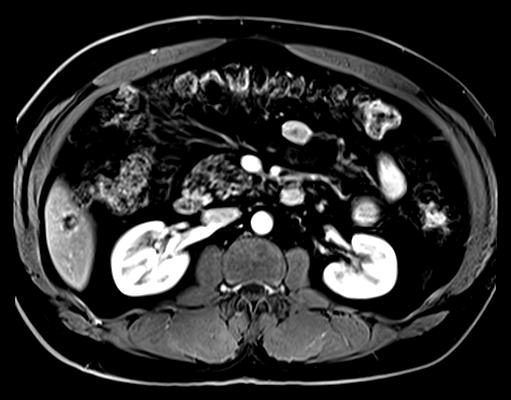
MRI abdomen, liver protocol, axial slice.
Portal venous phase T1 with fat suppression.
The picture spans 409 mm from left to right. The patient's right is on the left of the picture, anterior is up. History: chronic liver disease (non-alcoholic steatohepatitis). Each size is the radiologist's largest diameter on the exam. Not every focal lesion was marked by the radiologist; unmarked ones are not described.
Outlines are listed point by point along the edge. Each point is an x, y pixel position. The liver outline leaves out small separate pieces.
The liver's border passes through 60,184 62,184 84,210 89,221 90,231 92,234 92,256 90,258 86,277 79,286 75,286 70,283 60,273 52,257 51,247 49,245 48,205 52,192.